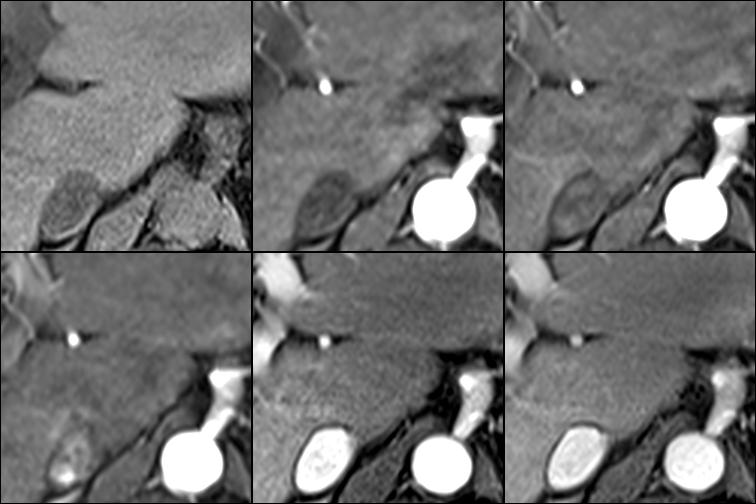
Hepatic MRI with gadolinium, six enlarged views of one part of the liver in one picture.
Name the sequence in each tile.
Top row, left to right: pre-contrast T1; first of three arterial acquisitions; arterial phase, second of three in one breath-hold. Bottom row: arterial phase, third of three in one breath-hold; portal venous phase; delayed phase.
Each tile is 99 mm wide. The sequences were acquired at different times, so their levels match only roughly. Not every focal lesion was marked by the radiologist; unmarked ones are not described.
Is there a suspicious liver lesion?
This patient had no HCC. The liver is cirrhotic.